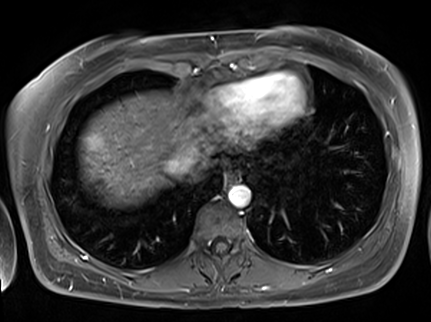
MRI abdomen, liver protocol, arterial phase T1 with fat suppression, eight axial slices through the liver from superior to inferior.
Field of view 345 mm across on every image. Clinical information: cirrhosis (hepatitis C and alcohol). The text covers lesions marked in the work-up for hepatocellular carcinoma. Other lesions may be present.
1. An observation of 1.6 cm in segment 8 shows arterial phase hyperenhancement.
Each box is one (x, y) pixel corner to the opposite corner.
The observation in segment 8 lies within (86, 134) to (103, 149).
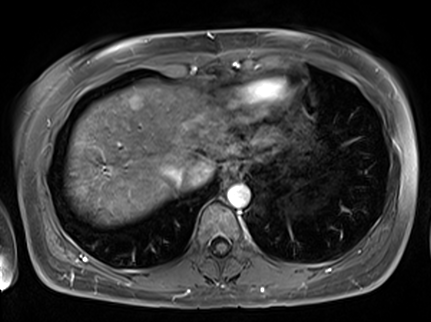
2. A 1.2 cm observation in segment 4 enhances more than the liver in the arterial phase. Bounding box of the observation in segment 4: (130, 96) to (142, 109).
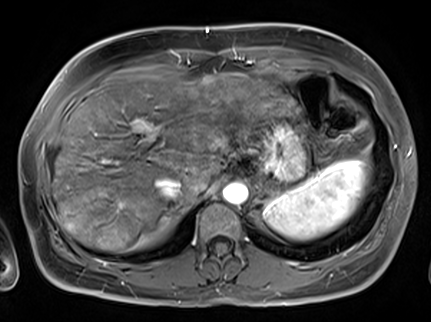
3.
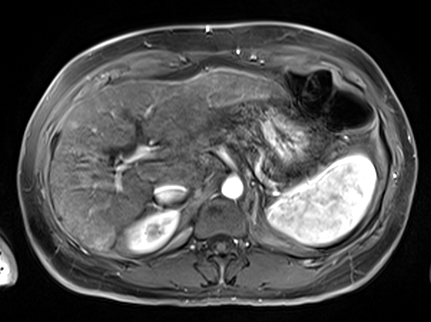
4.
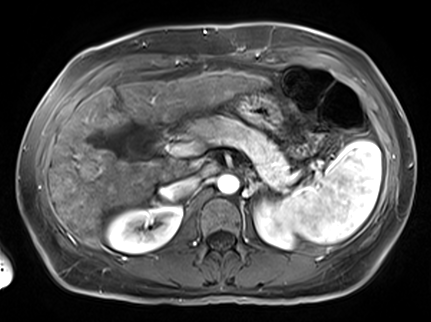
5. An observation of 1.6 cm in segment 5 is hyperintense in the arterial phase. The observation in segment 5 lies within (80, 163) to (98, 181).
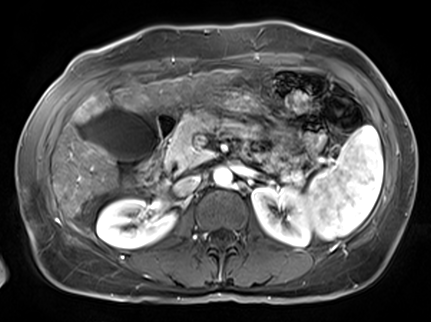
6.
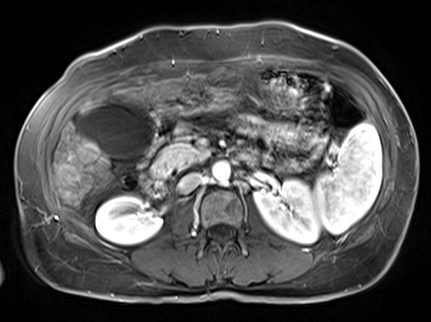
7. A 2.1 cm observation in segment 6 is hyperintense in the arterial phase. Bounding box of the 21 mm observation in segment 6: (59, 165) to (78, 185). An observation of 1.8 cm in segment 6 is brighter than the liver in the arterial phase. Bounding box of the 18 mm observation in segment 6: (80, 143) to (99, 162).
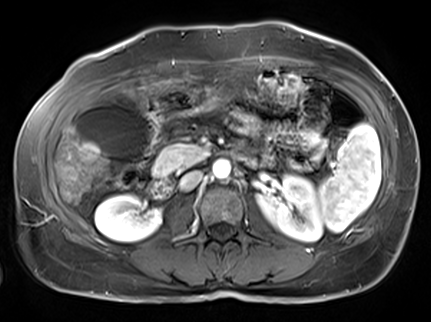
8. The 21 mm observation in segment 6 is seen again. Position of the 21 mm observation in segment 6: (61, 166) to (78, 184). The 18 mm observation in segment 6 is seen again. Bounding box of the 18 mm observation in segment 6: (80, 143) to (99, 164).
Marked on the whole exam (five): observation of 2.1 cm in segment 6, LR-5, HCC by imaging; observation of 1.8 cm in segment 6, LR-5, HCC by imaging; 1.6 cm segment 8 observation, LR-5, HCC by imaging; observation of 1.6 cm in segment 5, LR-3, presumed dysplastic nodule; 1.2 cm segment 4 observation, LR-3, presumed dysplastic nodule. Recorded pattern: multiple tumors; Barcelona criteria: early stage. Background liver as recorded for the exam: extensive cirrhotic distortion and a nodular contour.